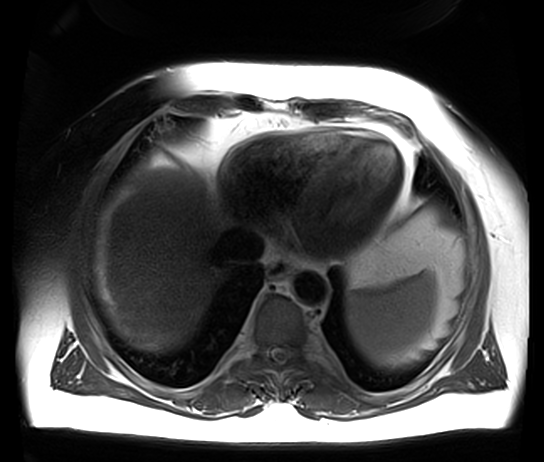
Liver MRI, transverse image.
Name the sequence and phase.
T2, fat suppression incomplete.
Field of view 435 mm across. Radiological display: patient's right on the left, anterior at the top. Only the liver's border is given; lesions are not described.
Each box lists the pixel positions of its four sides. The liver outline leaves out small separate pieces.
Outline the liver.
The liver lies within left=104, top=160, right=207, bottom=332.